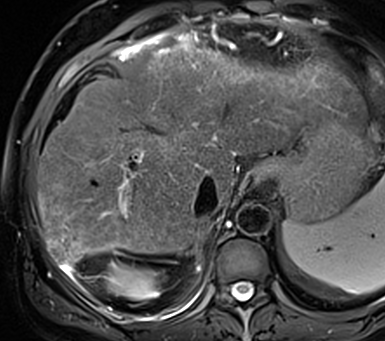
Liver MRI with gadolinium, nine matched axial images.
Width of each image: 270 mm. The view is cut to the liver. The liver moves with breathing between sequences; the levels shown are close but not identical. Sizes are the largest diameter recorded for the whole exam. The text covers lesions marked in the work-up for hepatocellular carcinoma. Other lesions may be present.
Image 1: Fat-suppressed T2. A 28 mm segment VIII nodule is about isointense to the liver on T2.
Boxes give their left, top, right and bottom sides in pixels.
Bounding box of the 28 mm nodule in segment VIII: left=85, top=119, right=110, bottom=139.
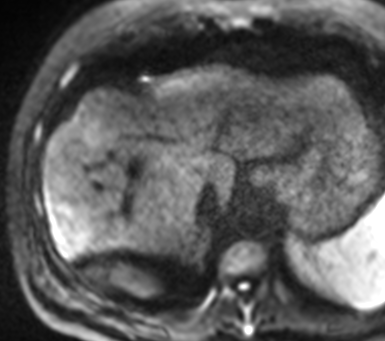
Image 2: DWI at high b-value (b = 800). The 28 mm nodule in segment VIII is hyperintense on high b-value diffusion. The 28 mm nodule in segment VIII lies within left=84, top=120, right=111, bottom=148.
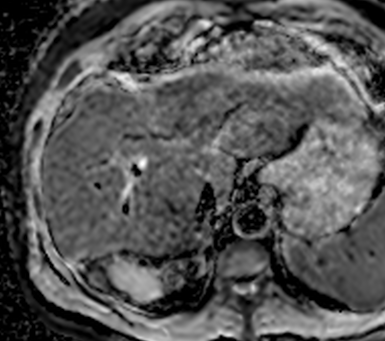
Image 3: ADC map. The 28 mm nodule in segment VIII is not visible on the ADC map.
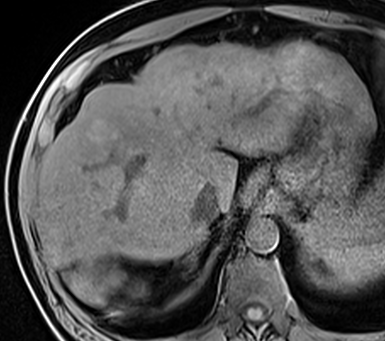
Image 4: Pre-contrast T1 with fat suppression. The 28 mm nodule in segment VIII is slightly brighter than the liver on pre-contrast T1. The 28 mm nodule in segment VIII lies within left=89, top=121, right=117, bottom=141.
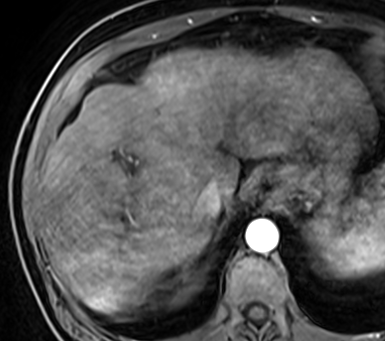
Image 5: First of three arterial acquisitions.
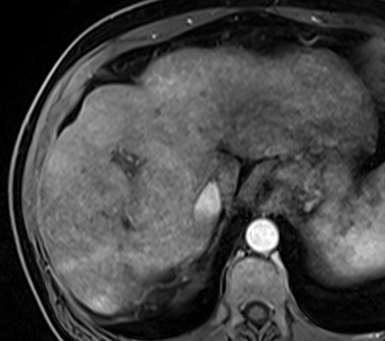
Image 6: Second of three arterial acquisitions.
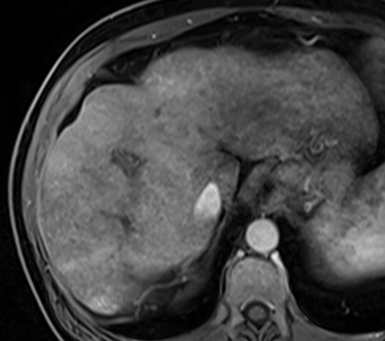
Image 7: Third of three arterial acquisitions. The 28 mm nodule in segment VIII is hyperintense in the arterial phase. Bounding box of the 28 mm nodule in segment VIII: left=87, top=118, right=119, bottom=144.
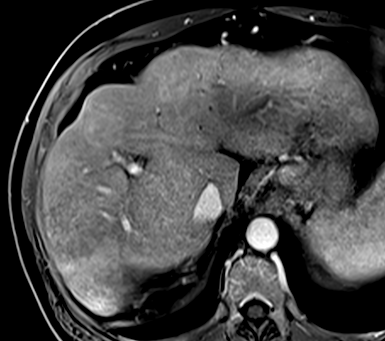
Image 8: Portal venous phase T1 with fat suppression. The 28 mm nodule in segment VIII shows no washout in the portal venous phase and is bordered by an enhancing capsule. Bounding box of the 28 mm nodule in segment VIII: left=89, top=118, right=117, bottom=144.
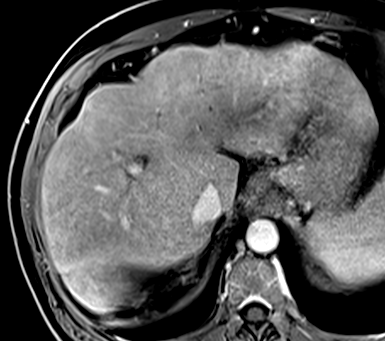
Image 9: T1 fat-sat after contrast, delayed phase. The 28 mm nodule in segment VIII does not wash out in the delayed phase and has an enhancing capsule. The 28 mm nodule in segment VIII lies within left=89, top=119, right=119, bottom=144.
Major features: arterial phase hyperenhancement and an enhancing capsule. LR-5 (definitely HCC). HCC by imaging criteria. A further 15 mm segment VIII nodule is also in view (LR-5, HCC by imaging).